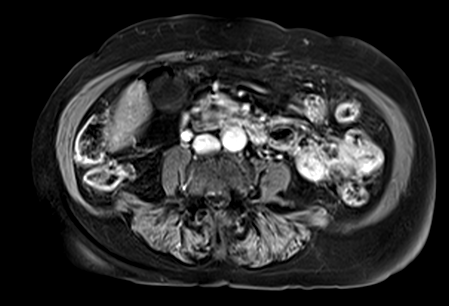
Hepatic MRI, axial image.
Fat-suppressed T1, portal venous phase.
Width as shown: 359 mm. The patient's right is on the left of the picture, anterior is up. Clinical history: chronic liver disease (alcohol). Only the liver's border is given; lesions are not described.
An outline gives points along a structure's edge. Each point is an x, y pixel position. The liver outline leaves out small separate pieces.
The outline of the liver runs through 137,82 143,85 144,92 150,102 150,114 146,122 133,135 128,136 120,142 111,144 108,142 106,136 108,121 126,90.